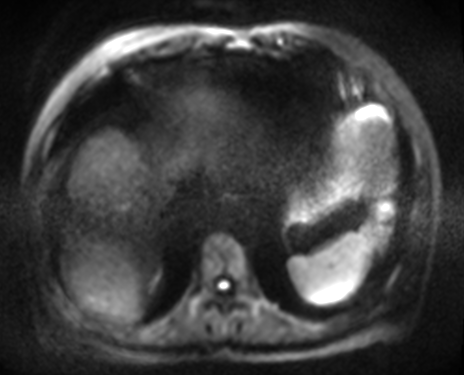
Liver MRI, diffusion-weighted, high b-value, b800, seven axial slices through the liver from superior to inferior.
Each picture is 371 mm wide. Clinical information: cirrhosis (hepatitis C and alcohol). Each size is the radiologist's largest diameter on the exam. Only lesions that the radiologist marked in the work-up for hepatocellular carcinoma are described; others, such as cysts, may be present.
Image 1 of 7
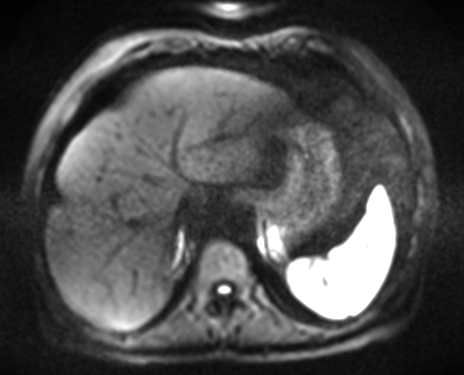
Image 2 of 7
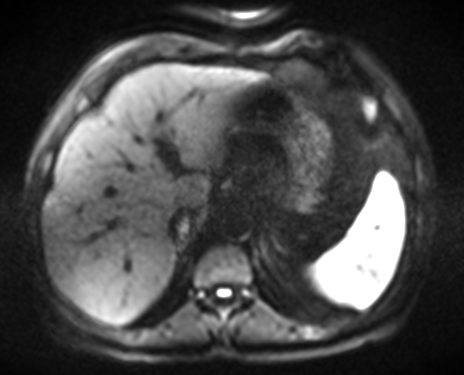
Image 3 of 7
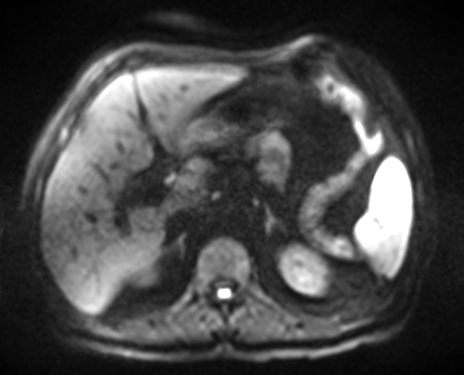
Image 4 of 7
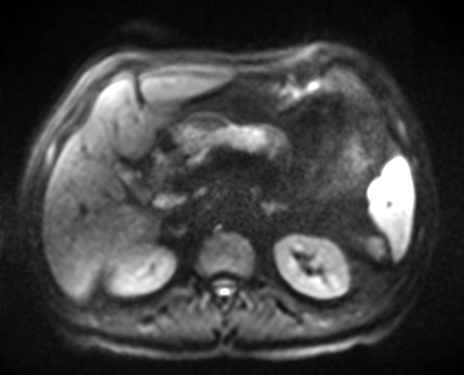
Image 5 of 7
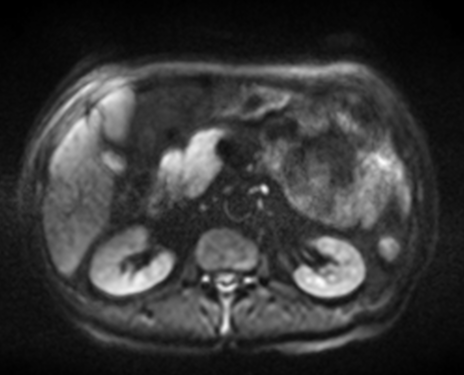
Image 6 of 7
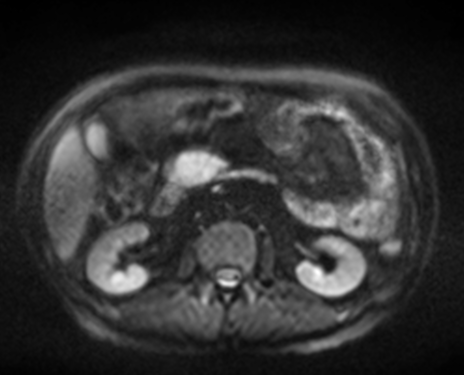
Image 7 of 7
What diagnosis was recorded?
No hepatocellular carcinoma was diagnosed in this patient.